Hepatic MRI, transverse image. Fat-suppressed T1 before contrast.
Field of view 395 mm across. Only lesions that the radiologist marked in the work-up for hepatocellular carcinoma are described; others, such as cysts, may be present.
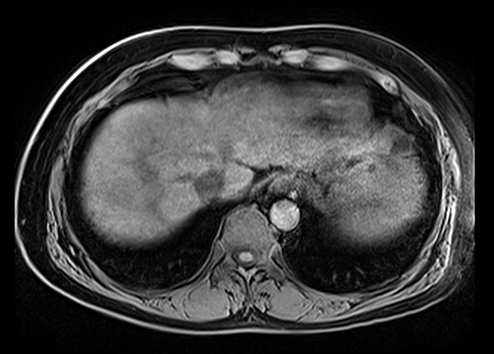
{"findings": "This image shows a 3.7 cm segment 2 lesion. It is about isointense to the liver on pre-contrast T1. It is cut away from its widest part here.",
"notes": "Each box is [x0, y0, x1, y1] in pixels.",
"position": "The lesion lies within [294, 139, 324, 163]."}